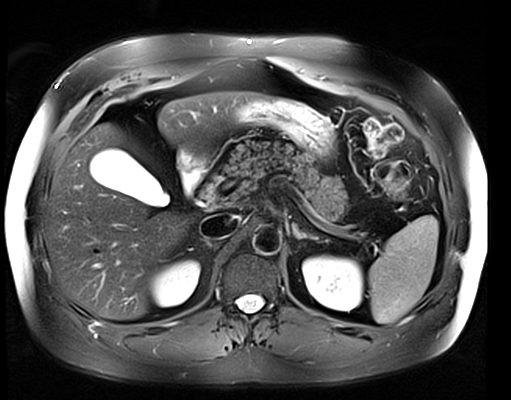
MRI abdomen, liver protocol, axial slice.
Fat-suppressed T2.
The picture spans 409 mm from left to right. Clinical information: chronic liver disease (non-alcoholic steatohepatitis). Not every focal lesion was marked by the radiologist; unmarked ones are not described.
{"impression": "No hepatocellular carcinoma was diagnosed in this patient."}